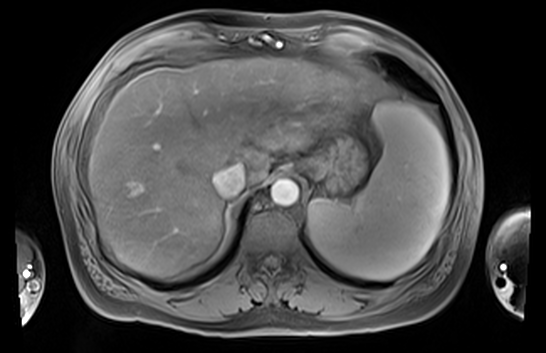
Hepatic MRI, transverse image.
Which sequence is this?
Fat-suppressed T1, arterial phase.
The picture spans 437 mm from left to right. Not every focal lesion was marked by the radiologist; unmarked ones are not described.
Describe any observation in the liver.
Lesion of 18 mm in segment 7. It enhances more than the liver in the arterial phase.
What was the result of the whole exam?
Reading of the full exam: LI-RADS category LR-5 (definitely HCC). HCC by imaging criteria.